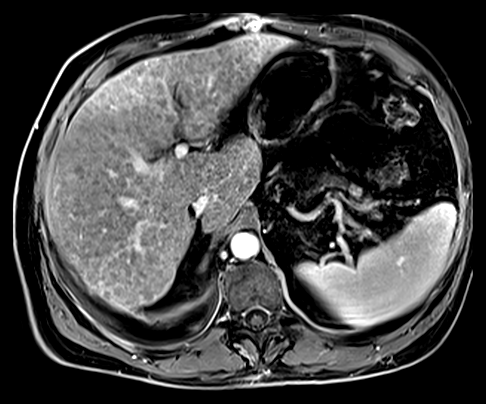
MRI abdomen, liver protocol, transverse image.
T1 fat-sat after contrast, delayed phase.
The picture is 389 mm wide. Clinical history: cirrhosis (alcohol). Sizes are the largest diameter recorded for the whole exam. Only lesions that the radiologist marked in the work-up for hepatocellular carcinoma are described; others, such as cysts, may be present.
This patient had no HCC.